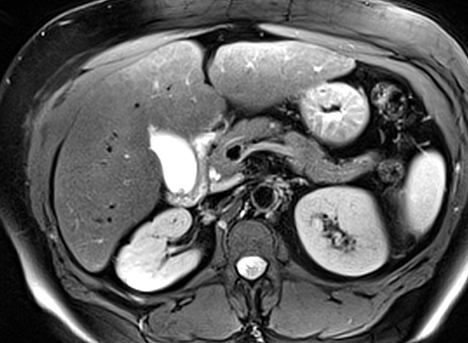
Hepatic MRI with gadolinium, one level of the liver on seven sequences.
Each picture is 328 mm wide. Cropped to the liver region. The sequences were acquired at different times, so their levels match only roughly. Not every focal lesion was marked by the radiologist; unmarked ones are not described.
Image 1: T2 fat-sat.
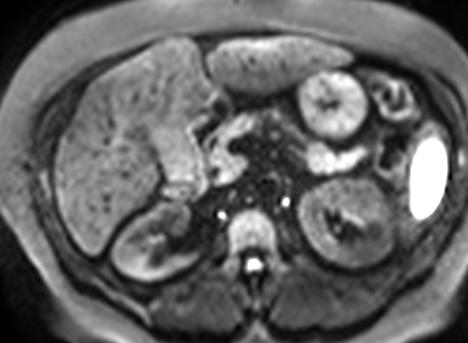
Image 2: Diffusion-weighted, high b-value (b = 800).
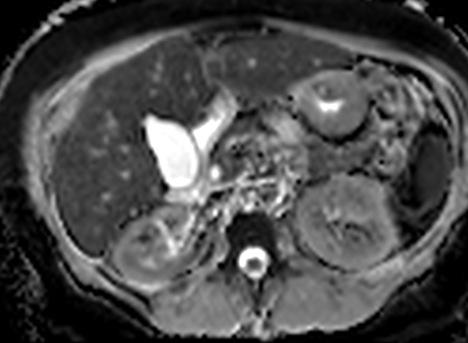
Image 3: ADC map.
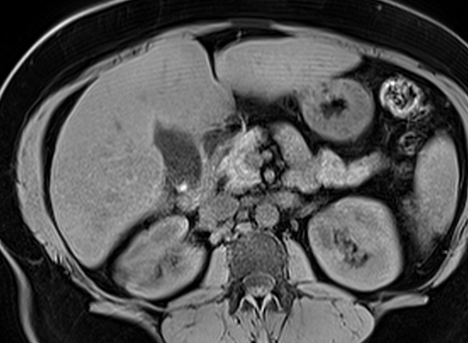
Image 4: Pre-contrast T1 with fat suppression.
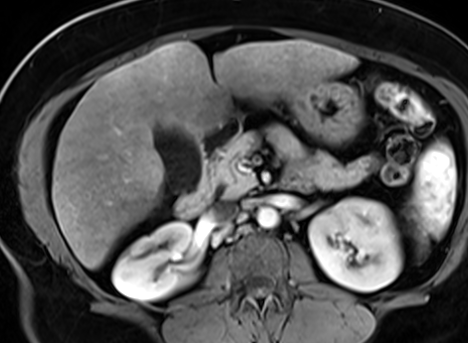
Image 5: Arterial phase T1 with fat suppression.
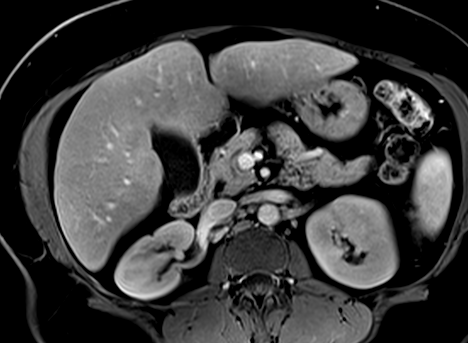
Image 6: Portal venous phase T1 with fat suppression.
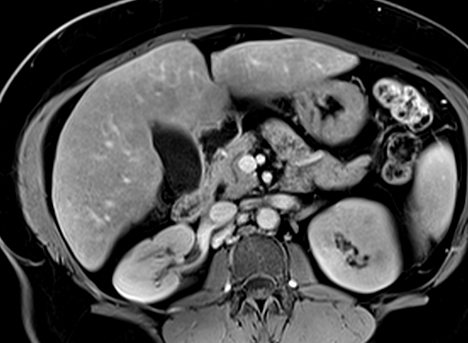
Image 7: Fat-suppressed T1, delayed phase.
- Impression: No HCC was found on this exam. The liver is cirrhotic.